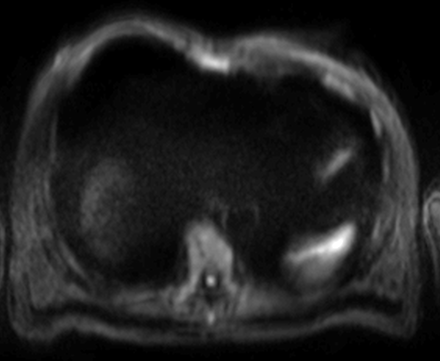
Hepatic MRI, diffusion-weighted, high b-value, b600, series of seven axial images through the liver, cranial to caudal.
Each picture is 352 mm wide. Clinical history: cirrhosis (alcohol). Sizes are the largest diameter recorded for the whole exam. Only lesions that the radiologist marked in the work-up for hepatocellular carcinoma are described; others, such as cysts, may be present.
1.
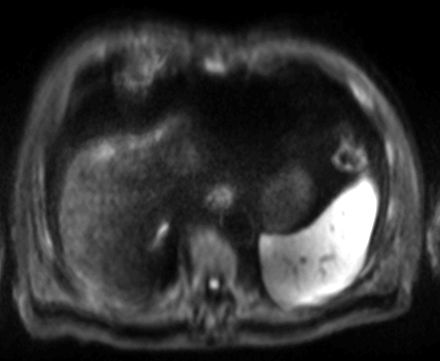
2.
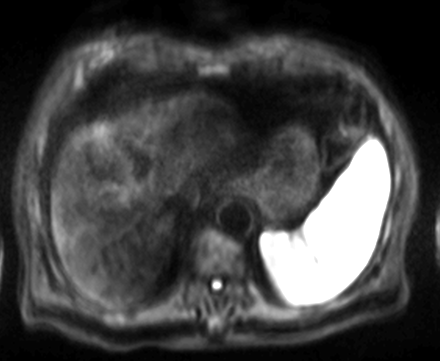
3.
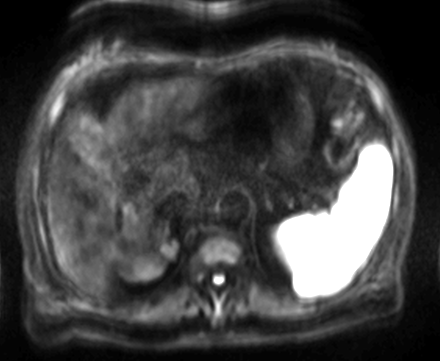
4.
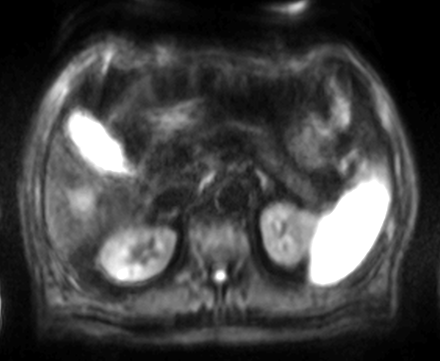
5. A lesion of 30 mm in segment V has high signal on high b-value diffusion.
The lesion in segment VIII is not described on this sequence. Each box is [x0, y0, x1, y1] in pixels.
The lesion in segment V lies within [69, 186, 95, 219].
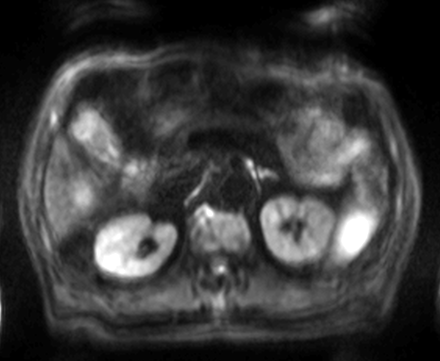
6. The lesion in segment V is seen again. The lesion in segment V lies within [74, 187, 93, 207].
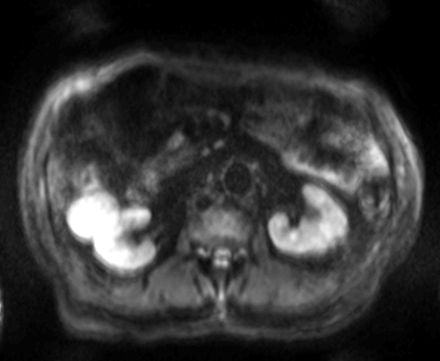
7.
- Impression: Marked on the whole exam (two): 30 mm segment V lesion, LR-5, HCC by imaging; lesion of 9 mm in segment VIII, LR-4, presumed dysplastic nodule. Recorded pattern: multiple tumors; Barcelona criteria: early stage. Background liver as recorded for the exam: extensive cirrhotic distortion and varices as a sign of portal hypertension.